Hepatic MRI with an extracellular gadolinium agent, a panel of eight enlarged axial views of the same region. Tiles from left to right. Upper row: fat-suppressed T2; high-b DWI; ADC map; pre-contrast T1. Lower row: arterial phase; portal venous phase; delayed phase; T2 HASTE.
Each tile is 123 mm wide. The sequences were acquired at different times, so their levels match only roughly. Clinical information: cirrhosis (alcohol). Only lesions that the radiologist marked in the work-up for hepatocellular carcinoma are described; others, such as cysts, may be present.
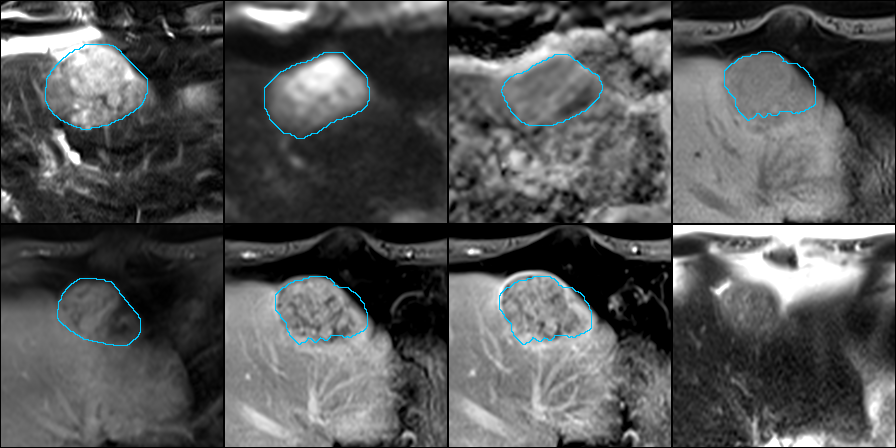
Description: A 62 mm lesion in segments II and III is seen. It is brighter than the liver on T2. It is markedly hyperintense on high b-value diffusion. It can be seen on the ADC map. It is darker than the liver on pre-contrast T1. It is darker than the liver in the arterial phase. It is darker than the liver in the portal venous phase (washout). It washes out in the delayed phase. The radiologist also recorded an enhancing capsule. Arterial phase hyperenhancement was recorded for this lesion but is not obvious on these views. It is cut away from its widest part on these views.
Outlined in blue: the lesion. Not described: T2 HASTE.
IMPRESSION: Lesion of 62 mm in segments II and III. Major LI-RADS features recorded: arterial phase hyperenhancement, washout and an enhancing capsule. Also recorded: mosaic architecture and necrosis. LR-5 (definitely HCC). HCC by imaging criteria.